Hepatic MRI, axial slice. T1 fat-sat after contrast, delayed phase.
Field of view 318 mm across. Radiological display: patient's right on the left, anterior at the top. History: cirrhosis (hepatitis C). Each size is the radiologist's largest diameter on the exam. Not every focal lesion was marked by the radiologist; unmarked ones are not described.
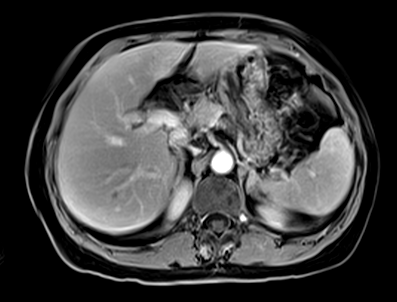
This image shows a lesion of 14 mm in segment VI. It is darker than the liver in the delayed phase (washout). This slice passes off its center.
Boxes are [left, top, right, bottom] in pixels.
The lesion lies within [112, 191, 118, 196]. Reading of the full exam: LR-M, probably or definitely malignant, not specific for HCC. Tissue diagnosis: moderately differentiated HCC.